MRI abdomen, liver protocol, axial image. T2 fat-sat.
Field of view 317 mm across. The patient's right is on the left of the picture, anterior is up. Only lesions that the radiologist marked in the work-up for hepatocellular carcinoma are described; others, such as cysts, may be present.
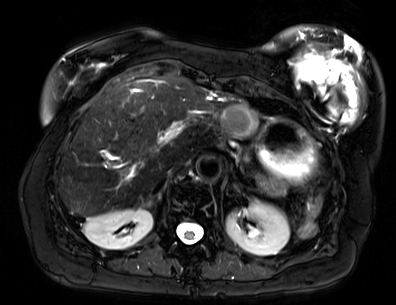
Description: This image shows a 32 mm mass in the liver. It has high signal on T2.
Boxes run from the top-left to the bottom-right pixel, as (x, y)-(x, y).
The mass lies within (221, 105)-(257, 138).